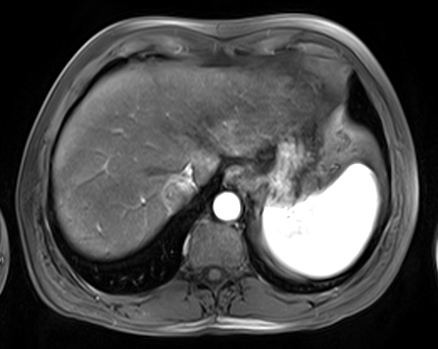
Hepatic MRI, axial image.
Arterial phase T1 with fat suppression.
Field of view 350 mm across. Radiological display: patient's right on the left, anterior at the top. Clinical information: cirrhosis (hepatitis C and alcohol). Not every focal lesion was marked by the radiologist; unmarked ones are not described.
Findings: Lesion of 32 mm in segment 7. It shows arterial phase hyperenhancement.
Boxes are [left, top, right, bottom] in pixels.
The lesion lies within [163, 180, 197, 212].